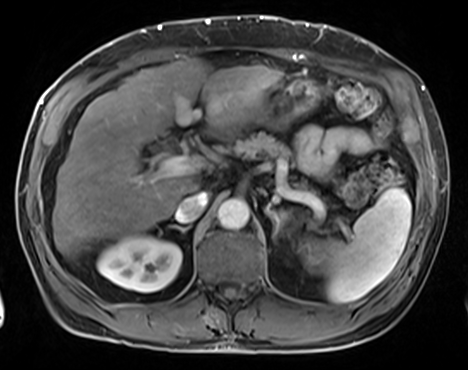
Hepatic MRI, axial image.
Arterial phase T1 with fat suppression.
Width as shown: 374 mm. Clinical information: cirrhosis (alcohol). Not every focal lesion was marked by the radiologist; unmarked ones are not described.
This image shows a 16 mm lesion in segment III. It enhances more than the liver in the arterial phase.
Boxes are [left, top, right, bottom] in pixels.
The lesion lies within [207, 101, 222, 116].